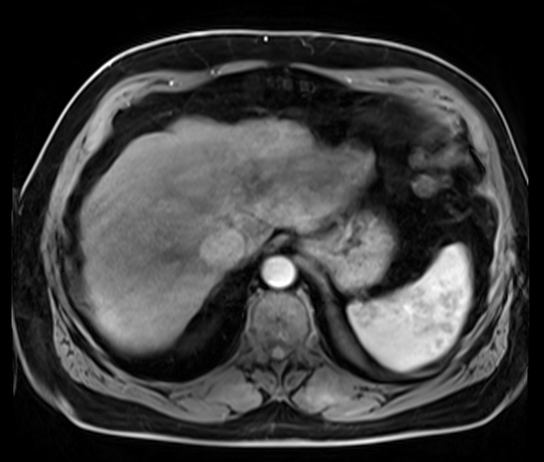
Liver MRI, axial slice.
Fat-suppressed T1, arterial phase.
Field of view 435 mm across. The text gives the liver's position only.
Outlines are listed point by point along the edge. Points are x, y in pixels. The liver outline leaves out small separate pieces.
The liver's border passes through (198, 119) (205, 120) (221, 127) (231, 128) (246, 128) (258, 124) (274, 124) (289, 127) (304, 133) (312, 146) (318, 151) (352, 151) (360, 154) (366, 161) (366, 174) (359, 187) (342, 203) (312, 219) (277, 223) (246, 207) (236, 205) (234, 209) (240, 215) (255, 218) (267, 229) (267, 233) (249, 250) (243, 232) (234, 224) (230, 224) (202, 237) (196, 248) (196, 256) (209, 269) (220, 273) (208, 283) (198, 300) (189, 310) (182, 324) (168, 339) (150, 345) (125, 345) (109, 333) (100, 319) (95, 287) (93, 284) (91, 262) (85, 239) (85, 223) (88, 209) (95, 195) (119, 171) (139, 147) (150, 140) (173, 137) (177, 134) (180, 126) (185, 121).